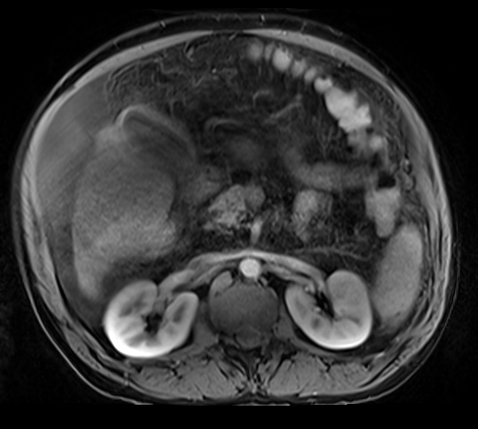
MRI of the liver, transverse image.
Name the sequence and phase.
T1 fat-sat after contrast, arterial phase.
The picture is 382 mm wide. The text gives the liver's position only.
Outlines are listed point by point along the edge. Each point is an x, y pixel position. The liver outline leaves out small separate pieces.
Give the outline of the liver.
The liver's border passes through (110, 130) (116, 132) (122, 138) (135, 163) (164, 184) (167, 190) (163, 223) (166, 235) (160, 245) (149, 252) (123, 253) (114, 257) (100, 273) (94, 293) (91, 295) (88, 292) (80, 273) (78, 262) (77, 225) (85, 184) (89, 170) (97, 155) (98, 140) (105, 132).